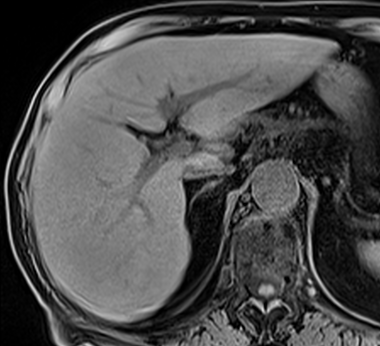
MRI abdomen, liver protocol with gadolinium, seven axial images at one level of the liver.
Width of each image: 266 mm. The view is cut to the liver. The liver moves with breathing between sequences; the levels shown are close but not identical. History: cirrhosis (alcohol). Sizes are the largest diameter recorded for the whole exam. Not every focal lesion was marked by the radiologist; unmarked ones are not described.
(1/7) Unenhanced T1 fat-sat.
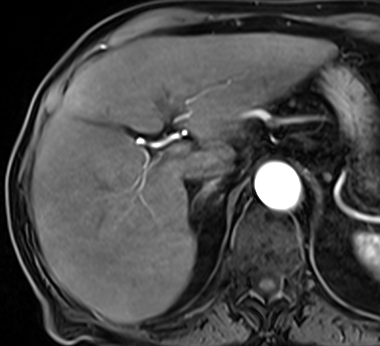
(2/7) T1 fat-sat after contrast, arterial phase.
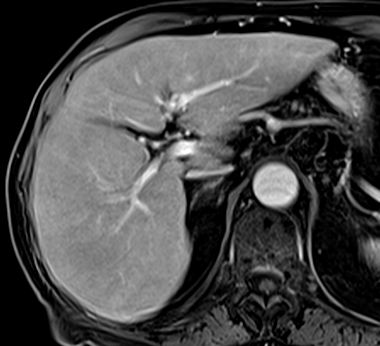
(3/7) T1 fat-sat after contrast, portal venous phase.
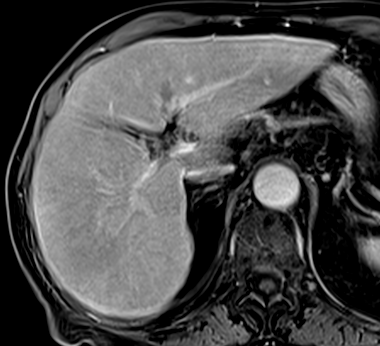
(4/7) Fat-suppressed T1, delayed phase.
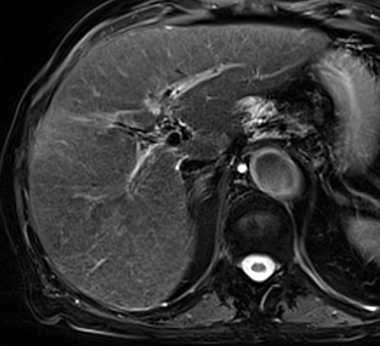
(5/7) Fat-suppressed T2.
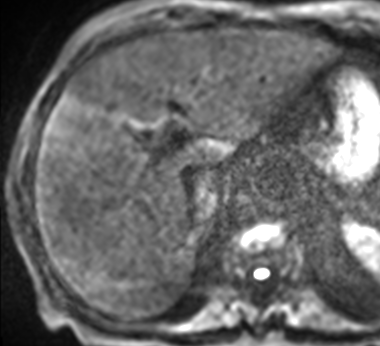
(6/7) DWI at high b-value, b800.
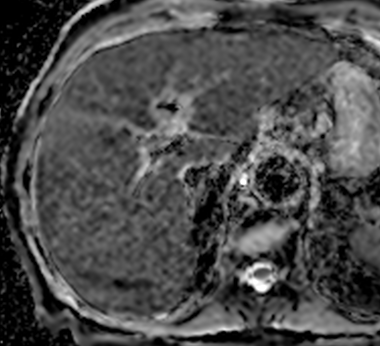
(7/7) Apparent diffusion coefficient map.
- Impression: No HCC was found on this exam.